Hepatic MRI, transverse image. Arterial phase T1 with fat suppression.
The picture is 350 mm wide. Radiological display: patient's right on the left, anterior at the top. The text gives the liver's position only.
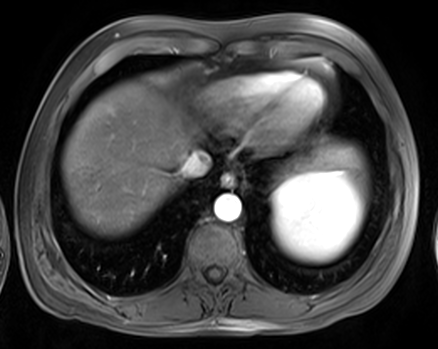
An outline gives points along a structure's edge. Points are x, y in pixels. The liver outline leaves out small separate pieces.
Liver outline: 184,65 198,65 204,71 207,113 209,115 212,128 202,133 192,143 185,157 177,165 177,175 179,178 178,187 163,199 135,227 119,234 103,234 91,229 84,224 77,215 74,205 70,201 69,192 65,183 65,153 69,146 72,133 82,120 87,109 106,92 131,82 136,77 156,74 164,70 178,69.